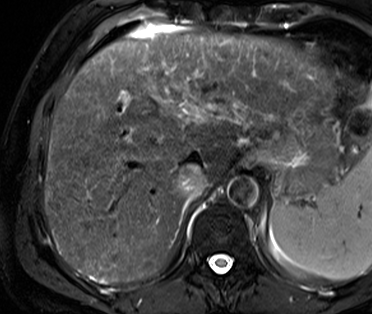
Hepatic MRI with extracellular contrast, one level of the liver on six sequences.
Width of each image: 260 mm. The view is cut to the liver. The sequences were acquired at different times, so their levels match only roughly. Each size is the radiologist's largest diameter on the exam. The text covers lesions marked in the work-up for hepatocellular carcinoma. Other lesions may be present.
Image 1: T2 fat-sat. A 32 mm segment 7 lesion is brighter than the liver on T2.
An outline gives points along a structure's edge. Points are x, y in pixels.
Outline of the lesion: (187, 164) (198, 165) (201, 168) (207, 183) (201, 196) (196, 200) (179, 200) (171, 192) (171, 182) (178, 170) (183, 165).
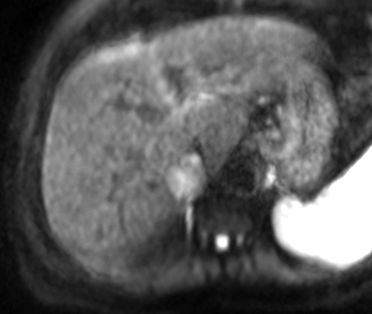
Image 2: DWI at high b-value, b600. The lesion is brighter than the liver on high b-value diffusion. Outline of the lesion: (186, 154) (196, 154) (198, 156) (201, 174) (205, 176) (206, 183) (198, 197) (190, 201) (181, 201) (172, 196) (168, 190) (166, 174) (168, 169) (180, 161).
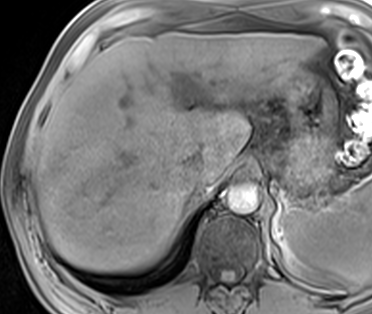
Image 3: Unenhanced T1 fat-sat. The lesion is about isointense to the liver on pre-contrast T1. Outline of the lesion: (181, 168) (196, 168) (200, 171) (205, 179) (205, 189) (201, 192) (186, 192) (178, 188) (172, 188) (170, 186) (170, 173) (173, 170).
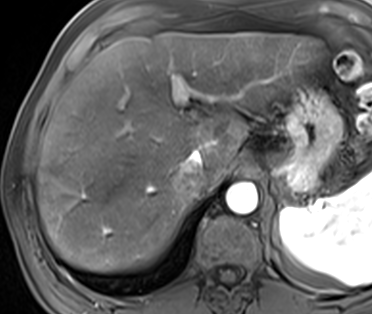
Image 4: Arterial phase T1 with fat suppression. The lesion is hyperenhancing in the arterial phase. The outline of the lesion runs through (190, 160) (196, 162) (202, 170) (205, 181) (204, 191) (194, 199) (184, 201) (176, 195) (172, 187) (172, 180) (178, 174) (180, 168).
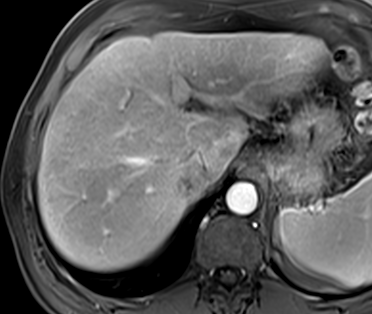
Image 5: T1 fat-sat after contrast, portal venous phase. The lesion washes out in the portal venous phase. The outline of the lesion runs through (186, 165) (199, 167) (208, 178) (208, 183) (204, 192) (195, 199) (183, 199) (176, 195) (172, 189) (172, 181) (176, 173).
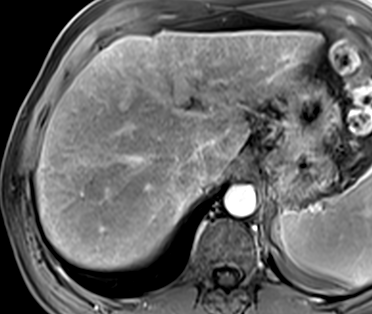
Image 6: Delayed phase T1 with fat suppression. The lesion has nearly the same signal as the liver in the delayed phase and is bordered by an enhancing capsule. The outline of the lesion runs through (193, 161) (199, 161) (201, 163) (201, 186) (195, 196) (179, 196) (173, 188) (177, 171) (187, 163).
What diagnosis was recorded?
32 mm segment 7 lesion. LR-5, definitely HCC. Biopsy showed moderately differentiated hepatocellular carcinoma.